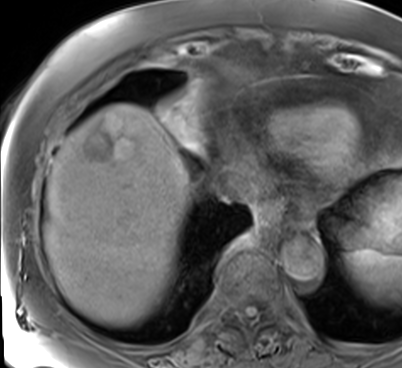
Liver MRI with gadolinium, six axial images at one level of the liver.
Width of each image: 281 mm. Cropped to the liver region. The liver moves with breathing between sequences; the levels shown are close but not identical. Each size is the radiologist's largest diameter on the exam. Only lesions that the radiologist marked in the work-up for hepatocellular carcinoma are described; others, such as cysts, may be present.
Image 1 of 6: Pre-contrast T1 with fat suppression. An observation of 57 mm in segment VIII is about isointense to the liver on pre-contrast T1.
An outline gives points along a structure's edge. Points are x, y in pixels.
The outline of the observation runs through 110,109 132,114 141,124 139,139 143,157 134,166 113,169 81,158 81,145 89,128.
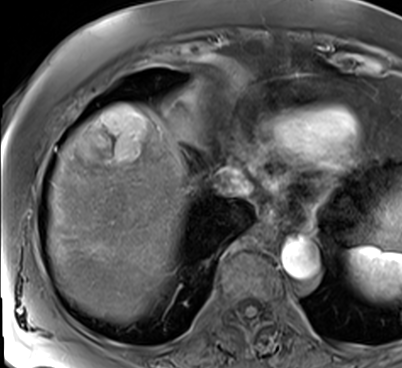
Image 2 of 6: Arterial phase T1 with fat suppression. The observation enhances more than the liver in the arterial phase. Outline of the observation: 123,103 136,108 147,118 149,123 141,153 132,161 124,159 117,164 84,166 79,161 76,151 82,134 101,113.
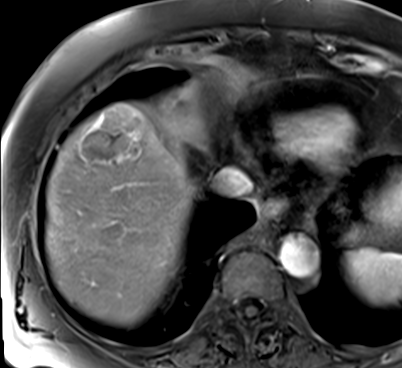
Image 3 of 6: Portal venous phase T1 with fat suppression. The observation is partly darker than the liver in the portal venous phase (subtle washout) and is bordered by an enhancing capsule. The outline of the observation runs through 117,104 126,104 141,114 144,123 141,130 142,146 137,159 124,164 84,161 79,154 82,137 96,123 106,108.
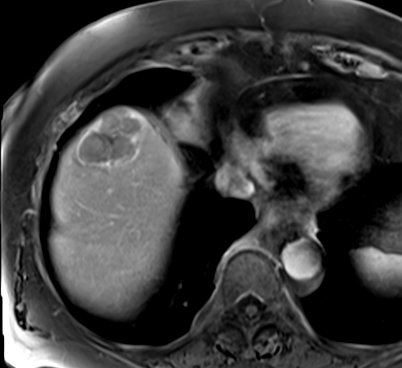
Image 4 of 6: Fat-suppressed T1, delayed phase. The observation shows washout in the delayed phase and has an enhancing capsule. Outline of the observation: 119,109 141,115 146,124 146,137 141,143 137,156 130,163 117,166 94,166 83,163 77,155 79,143 101,118.
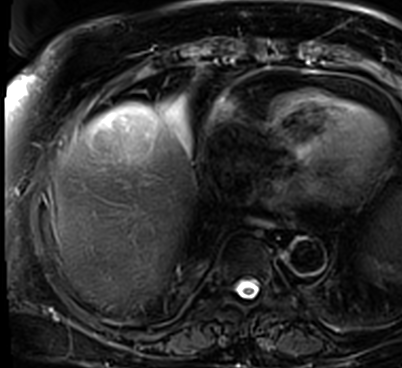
Image 5 of 6: Fat-suppressed T2. The observation has high signal on T2. The outline of the observation runs through 126,104 143,106 156,117 156,135 150,156 144,162 127,163 111,156 98,156 92,152 87,142 87,131 96,119 111,115.
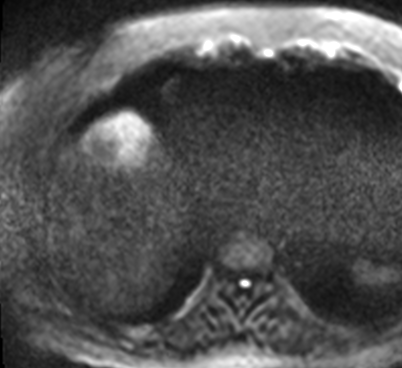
Image 6 of 6: DWI at high b-value (b = 800). The observation has high signal on high b-value diffusion. The outline of the observation runs through 127,109 131,109 149,129 149,157 139,169 99,165 82,148 82,138 88,127 101,117 113,111 125,111.
IMPRESSION: Observation of 57 mm in segment VIII. Further features on the exam: mosaic architecture and fat in the lesion. LI-RADS category LR-5 (definitely HCC). Diagnosed as hepatocellular carcinoma on imaging.